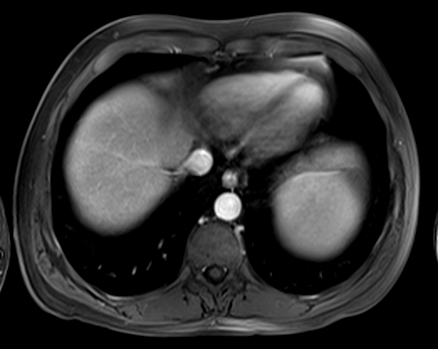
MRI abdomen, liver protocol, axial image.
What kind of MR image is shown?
Fat-suppressed T1, portal venous phase.
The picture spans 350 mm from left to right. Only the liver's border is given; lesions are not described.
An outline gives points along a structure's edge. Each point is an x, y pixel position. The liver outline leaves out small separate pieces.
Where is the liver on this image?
The outline of the liver runs through (145, 82) (178, 89) (180, 101) (188, 110) (197, 129) (197, 138) (192, 143) (187, 153) (172, 170) (175, 175) (175, 180) (170, 188) (159, 199) (148, 207) (138, 217) (138, 219) (133, 222) (118, 229) (103, 229) (91, 224) (82, 215) (74, 199) (74, 195) (70, 188) (69, 175) (67, 173) (70, 145) (85, 115) (103, 97) (114, 89) (118, 89) (129, 84) (143, 84).